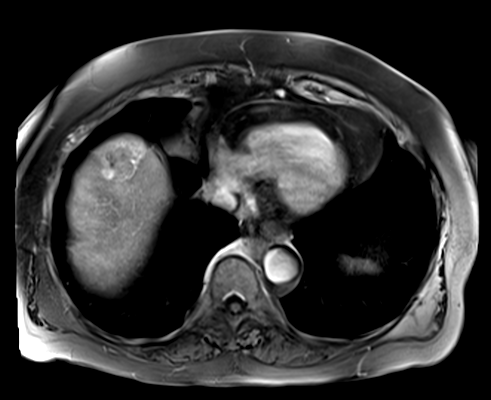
MRI of the liver, transverse image.
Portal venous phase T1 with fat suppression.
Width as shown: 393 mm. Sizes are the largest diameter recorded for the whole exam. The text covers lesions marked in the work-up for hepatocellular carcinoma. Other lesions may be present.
- Findings: 57 mm segment VIII lesion. It has nearly the same signal as the liver in the portal venous phase. An enhancing capsule in the portal venous phase was recorded for this lesion. Washout in the portal venous phase was recorded for this lesion and is subtle at most on this image.
- Impression: Reading of the full exam: LR-5, definitely HCC. Diagnosed as hepatocellular carcinoma on imaging.